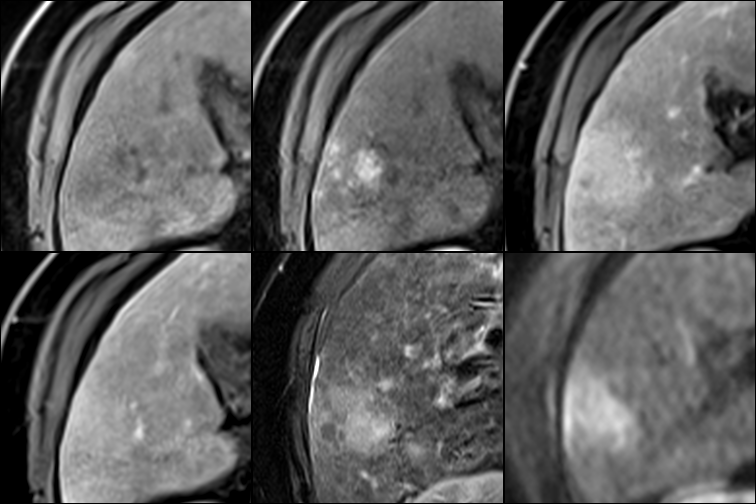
MRI abdomen, liver protocol with gadolinium, six enlarged views of one part of the liver in one picture.
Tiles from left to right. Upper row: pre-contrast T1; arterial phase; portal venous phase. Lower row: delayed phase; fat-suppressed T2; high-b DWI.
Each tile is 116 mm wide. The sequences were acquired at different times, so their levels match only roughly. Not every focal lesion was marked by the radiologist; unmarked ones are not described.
This image shows a mass of 63 mm in segments V, VI, VII and VIII. It is hyperenhancing in the arterial phase. It stays brighter than the liver in the portal venous phase (no washout) and has no enhancing capsule. It stays brighter than the liver in the delayed phase (no washout). It is hyperintense on T2. It is hyperintense on high b-value diffusion. It cannot be told from the liver on pre-contrast T1. It is cut away from its widest part on these views.
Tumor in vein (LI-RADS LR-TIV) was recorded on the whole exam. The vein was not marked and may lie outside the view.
Also recorded: mosaic architecture. Biopsy: hepatocellular carcinoma.